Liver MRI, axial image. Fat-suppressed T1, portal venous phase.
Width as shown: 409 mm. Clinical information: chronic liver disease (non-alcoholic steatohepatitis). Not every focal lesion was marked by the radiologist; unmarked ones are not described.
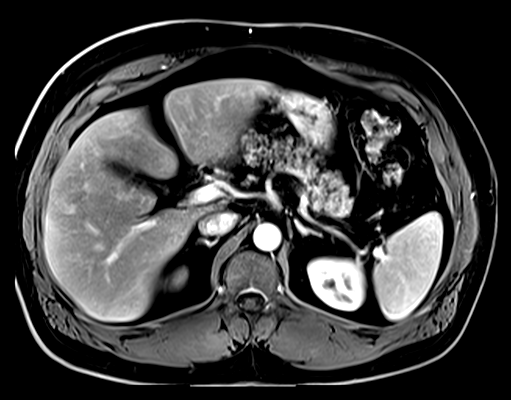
- Impression: No HCC was found on this exam.
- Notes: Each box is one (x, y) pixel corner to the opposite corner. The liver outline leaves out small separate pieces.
Bounding box of the liver: (48, 112) to (213, 319). Another part of it: (168, 82) to (264, 160).